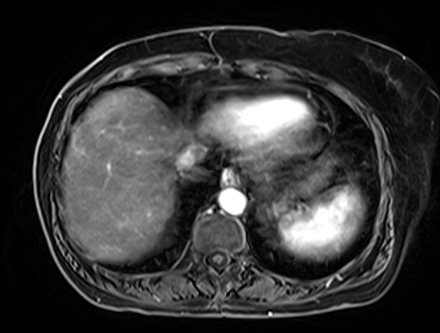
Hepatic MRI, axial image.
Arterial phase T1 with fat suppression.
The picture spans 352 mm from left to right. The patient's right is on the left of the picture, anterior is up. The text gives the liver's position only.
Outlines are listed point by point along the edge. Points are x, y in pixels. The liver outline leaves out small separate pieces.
Liver outline: 120,91 132,91 147,94 179,127 181,133 178,141 174,145 172,160 169,164 173,173 172,212 149,247 143,253 135,257 105,257 95,254 77,239 68,221 68,180 70,174 70,160 77,132 88,113 103,98 110,93.